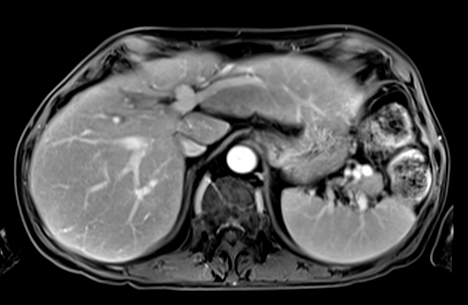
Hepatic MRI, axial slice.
Fat-suppressed T1, delayed phase.
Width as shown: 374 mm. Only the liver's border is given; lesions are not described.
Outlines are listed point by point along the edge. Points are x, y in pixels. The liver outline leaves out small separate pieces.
Liver outline: 158,52 227,53 230,55 233,53 265,53 268,55 314,56 324,61 339,75 341,75 352,86 354,93 352,101 347,107 346,114 341,122 322,123 312,122 310,120 280,119 278,117 264,116 260,113 230,113 225,118 230,128 221,135 212,138 203,147 190,156 184,174 183,199 178,212 177,222 175,224 174,231 162,248 148,252 142,257 131,258 129,260 105,260 103,258 90,257 80,252 76,252 63,245 56,238 37,204 34,189 31,184 32,151 44,127 69,101 90,89 108,75 122,69 130,62 151,53.